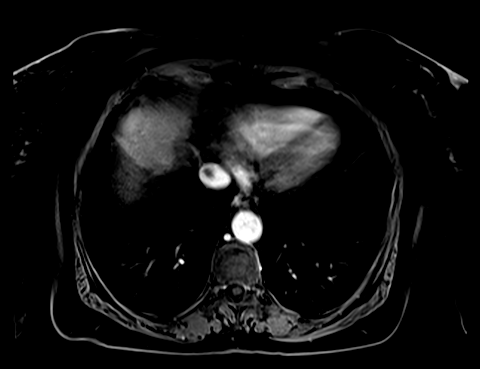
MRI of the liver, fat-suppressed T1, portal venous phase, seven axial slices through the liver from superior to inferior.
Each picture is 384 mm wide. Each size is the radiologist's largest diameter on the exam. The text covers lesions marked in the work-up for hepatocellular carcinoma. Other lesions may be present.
Image 1 of 7
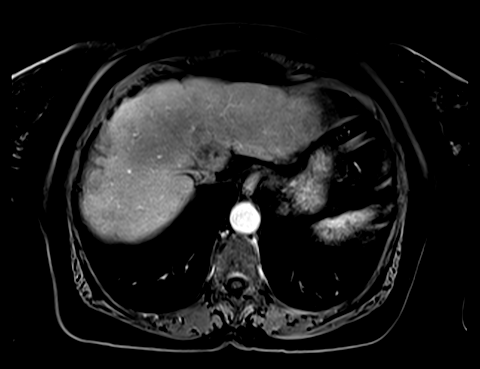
Image 2 of 7
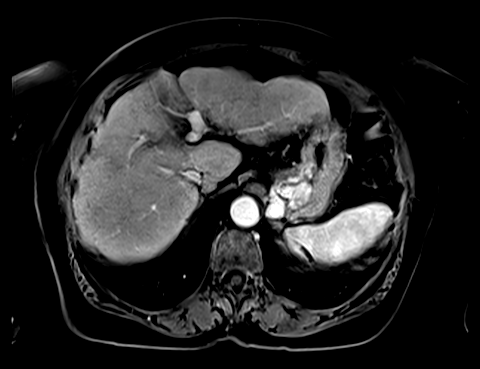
Image 3 of 7
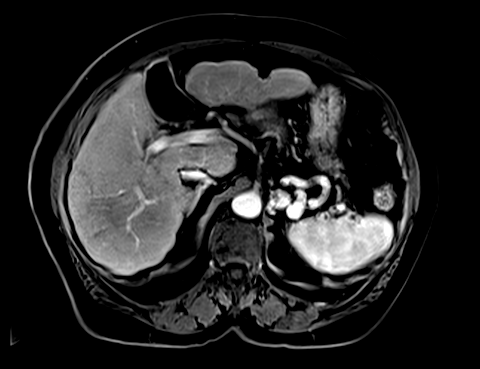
Image 4 of 7
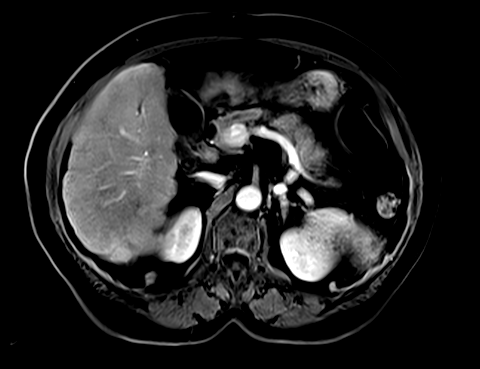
Image 5 of 7
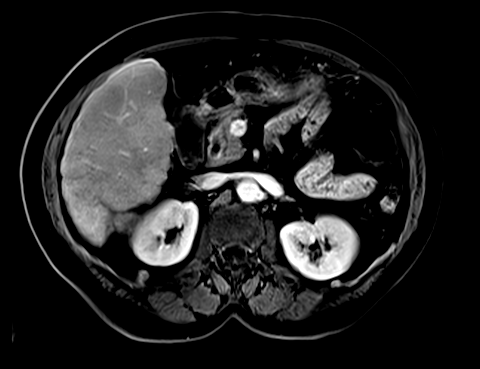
Image 6 of 7
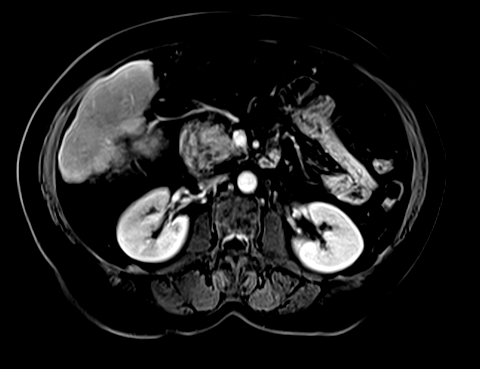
Image 7 of 7
No HCC was found on this exam. Known cirrhosis.